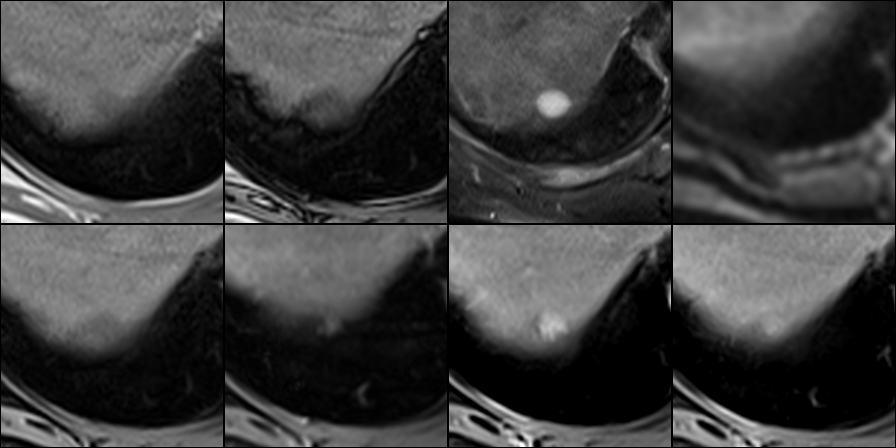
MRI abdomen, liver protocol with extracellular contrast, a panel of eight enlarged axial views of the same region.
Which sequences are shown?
Tiles from left to right. Upper row: in-phase T1; opposed-phase T1; fat-suppressed T2; high-b DWI. Lower row: pre-contrast T1; arterial phase; portal venous phase; delayed phase.
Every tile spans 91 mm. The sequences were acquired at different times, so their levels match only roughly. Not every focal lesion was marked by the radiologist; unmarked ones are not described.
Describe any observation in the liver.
A lesion of 15 mm in segment VII is seen. It is markedly hyperintense on T2. It has low signal on pre-contrast T1. It is darker than the liver in the arterial phase. It stays brighter than the liver in the portal venous phase (no washout) and has no enhancing capsule. It shows no washout in the delayed phase.
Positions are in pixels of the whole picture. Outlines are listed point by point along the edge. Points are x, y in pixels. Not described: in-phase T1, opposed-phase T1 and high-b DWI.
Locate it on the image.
Outline of the lesion on the fat-suppressed T2 tile: 546,89 558,89 569,98 569,107 562,116 541,113 537,98.
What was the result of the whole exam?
15 mm segment VII lesion. LR-2, probably benign. Recorded as a hemangioma.